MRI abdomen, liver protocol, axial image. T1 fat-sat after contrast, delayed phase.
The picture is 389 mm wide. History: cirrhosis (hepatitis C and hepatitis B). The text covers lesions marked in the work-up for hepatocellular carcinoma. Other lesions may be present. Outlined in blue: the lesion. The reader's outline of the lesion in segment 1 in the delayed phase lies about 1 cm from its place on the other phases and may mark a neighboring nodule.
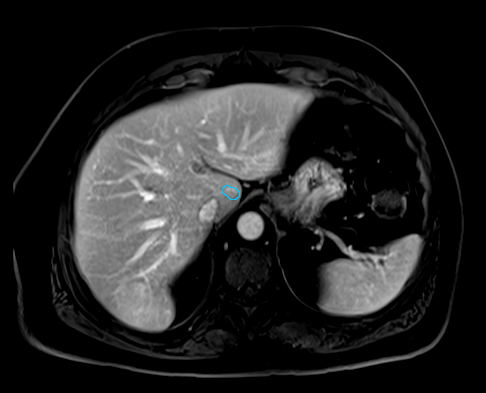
FINDINGS: This image shows a lesion in segment 1. It has nearly the same signal as the liver in the delayed phase.